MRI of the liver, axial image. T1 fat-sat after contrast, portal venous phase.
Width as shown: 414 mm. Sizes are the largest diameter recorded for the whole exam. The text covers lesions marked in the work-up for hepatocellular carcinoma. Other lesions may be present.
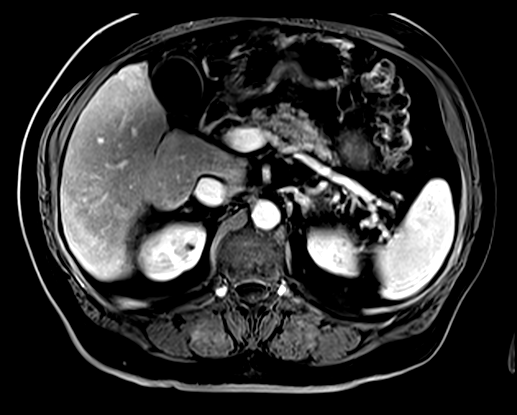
Lesion of 12 mm in segment VI. It has nearly the same signal as the liver in the portal venous phase and has no enhancing capsule. Washout in the portal venous phase was recorded for this lesion and is subtle at most on this image.
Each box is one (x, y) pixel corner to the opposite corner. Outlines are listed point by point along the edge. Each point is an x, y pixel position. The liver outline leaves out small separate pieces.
Position of the lesion: (115, 207) to (124, 216). With all sequences, the radiologist's category is LR-5 (definitely HCC). Diagnosed as hepatocellular carcinoma on imaging.
The outline of the liver runs through 143,64 145,64 143,72 147,79 148,92 160,109 160,114 165,122 165,128 153,147 153,160 156,161 158,149 168,133 181,133 204,146 217,149 231,157 239,158 242,161 240,186 234,192 231,192 230,184 225,176 213,171 204,171 189,188 186,199 179,206 173,209 160,209 153,201 135,219 129,231 125,247 125,262 131,274 122,278 104,278 79,256 67,233 62,214 64,174 72,140 77,132 82,115 92,100 123,69.